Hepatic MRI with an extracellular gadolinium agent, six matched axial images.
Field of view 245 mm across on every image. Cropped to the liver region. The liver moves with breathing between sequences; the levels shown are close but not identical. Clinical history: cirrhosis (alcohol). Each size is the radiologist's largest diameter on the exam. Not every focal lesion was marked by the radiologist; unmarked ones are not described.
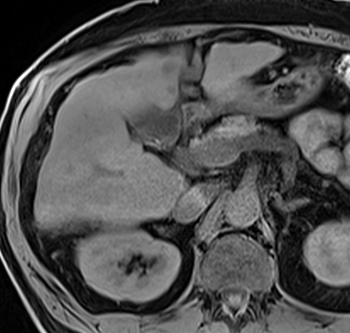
1. Fat-suppressed T1 before contrast. The 10 mm segment VI nodule has no correlate on pre-contrast T1.
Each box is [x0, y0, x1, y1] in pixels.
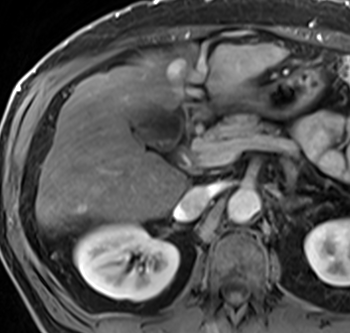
2. Fat-suppressed T1, arterial phase. The nodule is brighter than the liver in the arterial phase. Bounding box of the nodule: [75, 204, 86, 214].
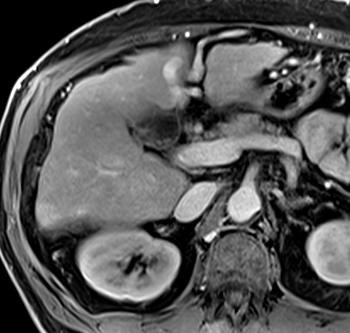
3. Fat-suppressed T1, portal venous phase. The nodule remains hyperintense to the liver in the portal venous phase without washout and shows no capsule. Bounding box of the nodule: [77, 208, 85, 214].
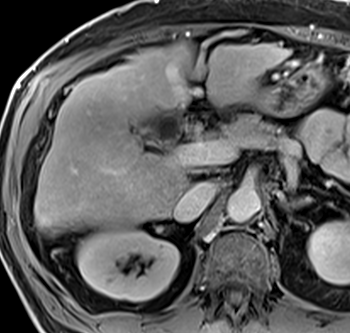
4. Fat-suppressed T1, delayed phase. The nodule shows no washout in the delayed phase. Bounding box of the nodule: [79, 202, 88, 209].
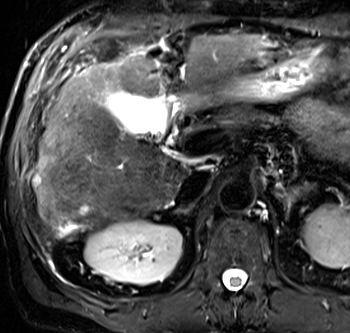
5. T2 with fat suppression. The nodule is brighter than the liver on T2. Position of the nodule: [79, 203, 88, 216].
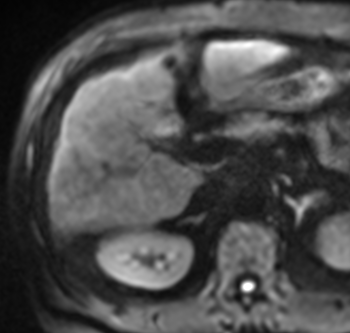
6. Diffusion-weighted, high b-value, b600. The nodule has no correlate on high b-value diffusion.
LR-2 (probably benign). Recorded as a hemangioma.